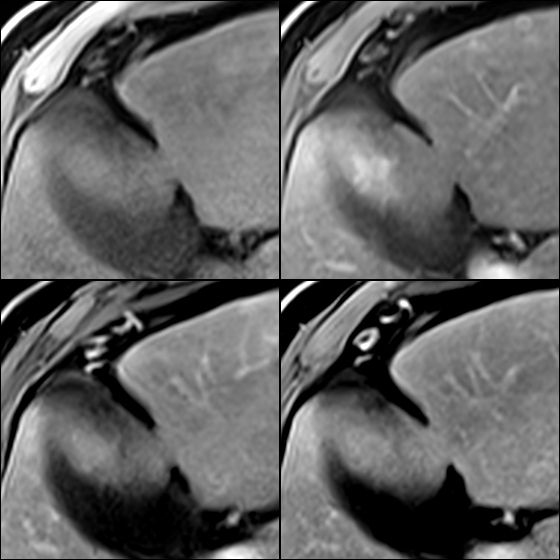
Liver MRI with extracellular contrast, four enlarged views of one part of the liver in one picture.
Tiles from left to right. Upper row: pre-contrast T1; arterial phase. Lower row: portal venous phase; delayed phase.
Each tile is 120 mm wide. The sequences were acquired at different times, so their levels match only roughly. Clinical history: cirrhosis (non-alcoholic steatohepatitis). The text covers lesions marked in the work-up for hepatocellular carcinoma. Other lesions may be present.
Findings: This image shows a 32 mm segment 4 lesion. It is about isointense to the liver on pre-contrast T1. It is hyperenhancing in the arterial phase. It stays brighter than the liver in the portal venous phase (no washout). It is about isointense to the liver in the delayed phase. An enhancing capsule in the delayed phase was recorded for this lesion. Washout in the delayed phase was recorded for this lesion and is subtle at most on these views.
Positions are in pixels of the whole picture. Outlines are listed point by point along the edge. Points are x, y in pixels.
On the arterial phase tile, the outline of the lesion runs through (357, 154) (387, 158) (390, 190) (384, 210) (375, 208) (364, 200) (358, 191) (355, 184). Outline of the lesion on the portal venous phase tile: (77, 428) (85, 431) (94, 440) (103, 440) (107, 444) (111, 468) (103, 481) (92, 478) (70, 459) (70, 441).
Conclusion: 32 mm segment 4 lesion. Major features: arterial phase hyperenhancement, washout and an enhancing capsule. LI-RADS category LR-5 (definitely HCC). Diagnosed as hepatocellular carcinoma on imaging.